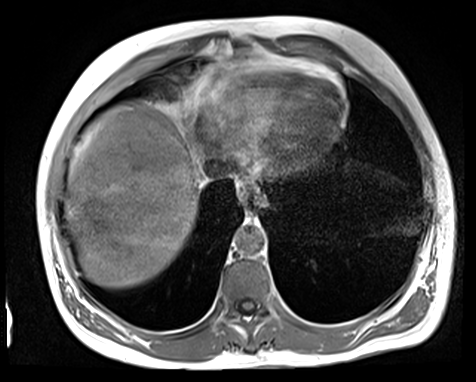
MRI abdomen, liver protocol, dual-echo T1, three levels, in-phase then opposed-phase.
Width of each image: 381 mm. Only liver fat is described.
(1/6) In-phase T1.
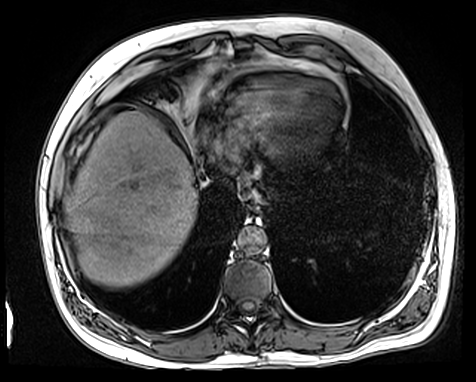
(2/6) T1 out-of-phase.
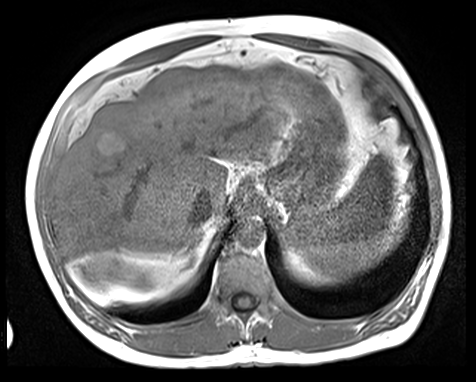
(3/6) In-phase T1.
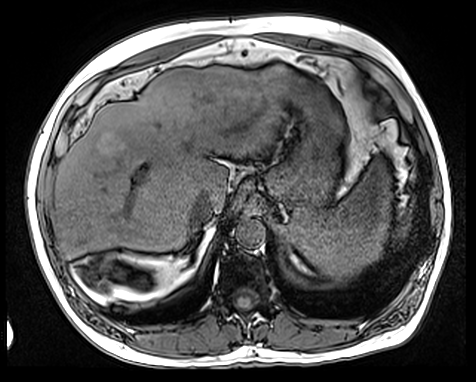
(4/6) T1 out-of-phase.
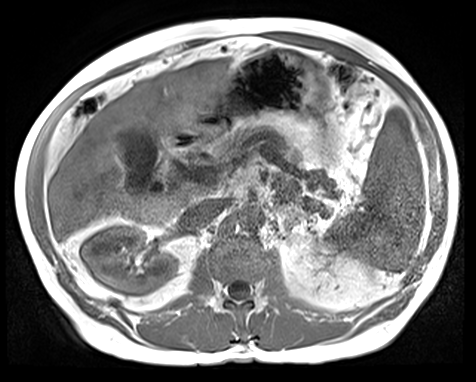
(5/6) In-phase T1.
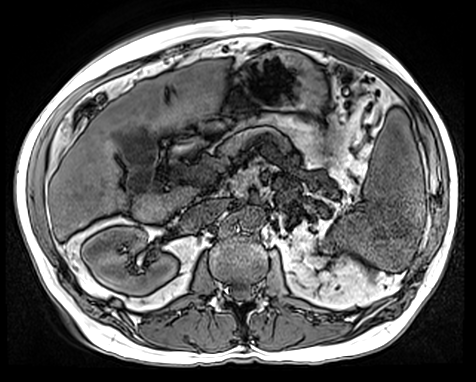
(6/6) T1 out-of-phase.
Reading: There is no clear signal loss from in-phase to opposed-phase.
IMPRESSION: No steatosis.